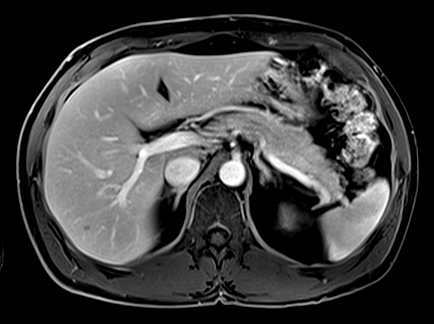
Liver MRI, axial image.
T1 fat-sat after contrast, portal venous phase.
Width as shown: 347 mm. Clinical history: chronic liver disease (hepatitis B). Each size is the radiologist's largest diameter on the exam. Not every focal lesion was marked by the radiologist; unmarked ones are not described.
Conclusion: No HCC was found on this exam.
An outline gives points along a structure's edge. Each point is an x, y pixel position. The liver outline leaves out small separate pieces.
The outline of the liver runs through 265,51 270,55 248,84 240,92 215,104 201,110 178,114 175,117 151,123 147,126 142,126 131,116 126,113 123,114 131,123 140,140 135,144 135,156 131,171 116,194 116,202 123,209 127,208 130,193 143,174 148,161 157,155 189,149 196,153 197,159 189,156 173,156 163,163 160,169 159,191 147,209 150,242 141,254 125,261 109,261 92,257 80,248 55,214 46,193 50,139 66,104 72,96 106,68 131,57 157,56 159,54 185,57 229,57.